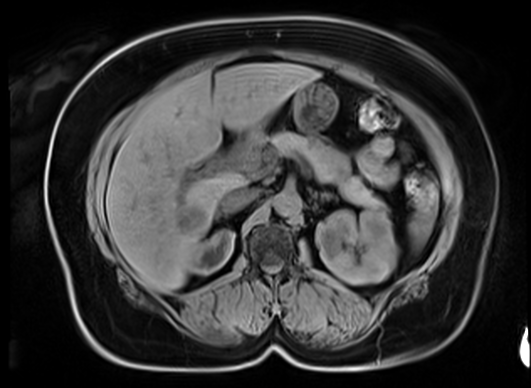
MRI of the liver, axial slice.
Fat-suppressed T1 before contrast.
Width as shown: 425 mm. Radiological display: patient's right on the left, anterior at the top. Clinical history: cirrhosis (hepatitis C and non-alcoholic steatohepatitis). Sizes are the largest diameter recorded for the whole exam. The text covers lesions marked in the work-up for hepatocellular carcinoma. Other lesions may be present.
Findings: This image shows a 30 mm segment VII lesion. It is hypointense on pre-contrast T1.
Summary: On the whole exam it was read as LR-5 (definitely HCC). Biopsy showed well differentiated hepatocellular carcinoma.